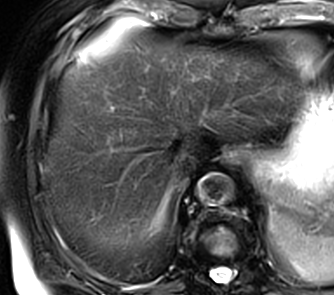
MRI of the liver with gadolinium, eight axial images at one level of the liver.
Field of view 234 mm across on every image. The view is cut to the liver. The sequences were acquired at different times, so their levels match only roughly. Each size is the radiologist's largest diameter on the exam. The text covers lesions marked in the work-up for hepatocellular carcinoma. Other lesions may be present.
(1/8) T2 fat-sat.
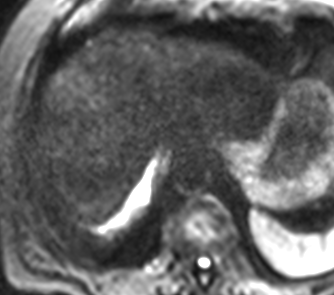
(2/8) Diffusion-weighted, high b-value, b800.
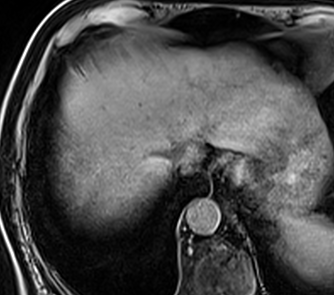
(3/8) Pre-contrast T1 with fat suppression.
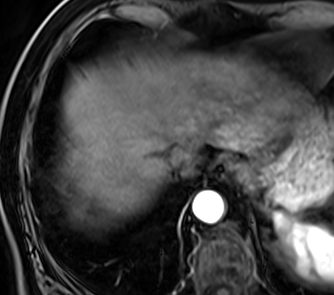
(4/8) First of three arterial acquisitions.
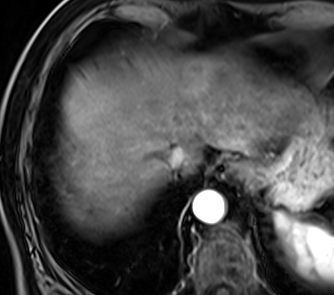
(5/8) Arterial phase, second of three in one breath-hold.
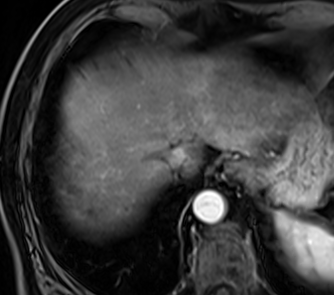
(6/8) Third of three arterial acquisitions.
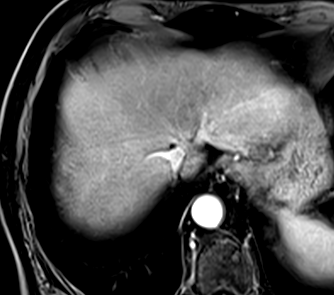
(7/8) Portal venous phase T1 with fat suppression.
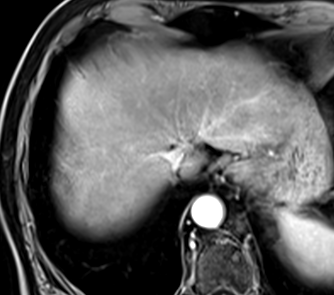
(8/8) T1 fat-sat after contrast, delayed phase.
This patient had no HCC. Background: cirrhosis.